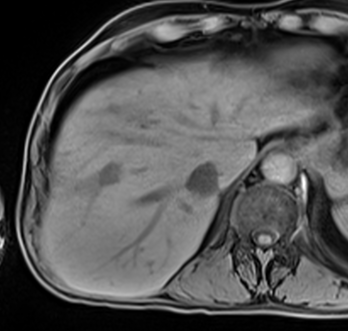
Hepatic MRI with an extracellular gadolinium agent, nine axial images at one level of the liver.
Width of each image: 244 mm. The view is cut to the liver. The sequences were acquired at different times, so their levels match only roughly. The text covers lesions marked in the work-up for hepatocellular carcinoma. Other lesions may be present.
1. Pre-contrast T1 with fat suppression.
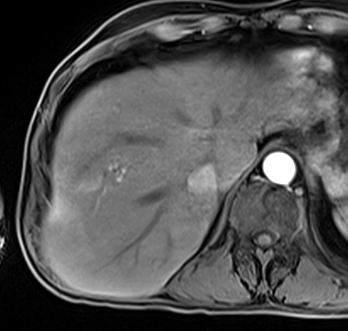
2. Arterial phase T1 with fat suppression.
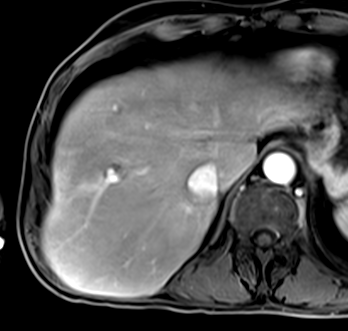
3. Portal venous phase T1 with fat suppression.
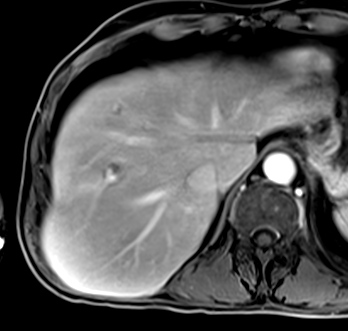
4. Fat-suppressed T1, delayed phase.
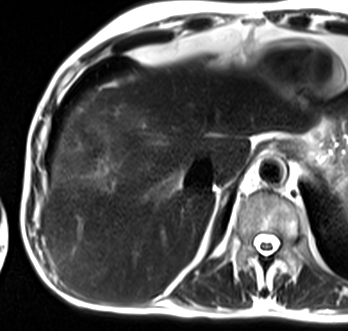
5. T2 HASTE.
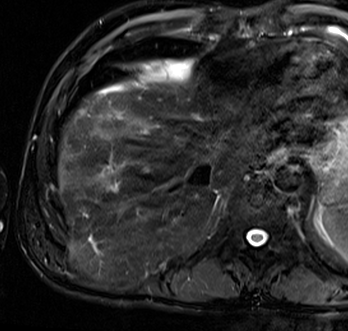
6. Fat-suppressed T2.
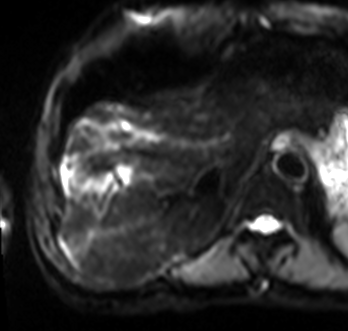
7. DWI at low b-value (b = 50 s/mm²).
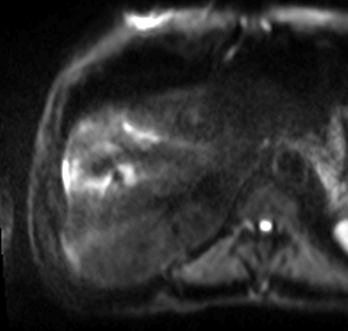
8. DWI at high b-value, b800.
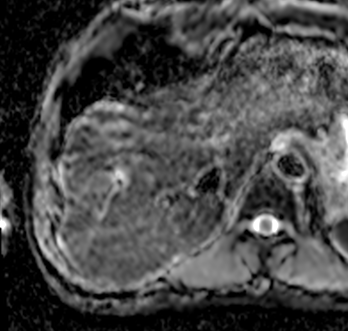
9. Apparent diffusion coefficient map.
Summary: This patient had no HCC. Known cirrhosis.